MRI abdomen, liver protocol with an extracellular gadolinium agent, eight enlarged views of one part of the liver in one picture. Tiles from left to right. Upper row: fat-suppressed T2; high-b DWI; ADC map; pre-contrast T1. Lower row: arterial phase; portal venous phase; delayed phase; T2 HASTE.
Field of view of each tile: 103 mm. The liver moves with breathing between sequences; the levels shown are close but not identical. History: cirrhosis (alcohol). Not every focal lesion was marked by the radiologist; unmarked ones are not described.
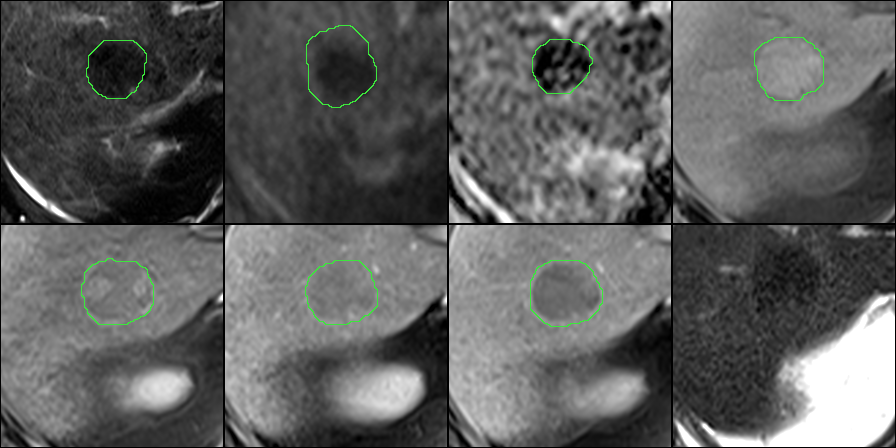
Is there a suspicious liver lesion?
There is a 34 mm segment 5 lesion. It is darker than the liver on T2. It can be seen on high b-value diffusion. It can be seen on the ADC map. It is hyperintense on pre-contrast T1. It is about isointense to the liver in the arterial phase. It washes out in the portal venous phase. It shows washout in the delayed phase. The radiologist also recorded an enhancing capsule. Arterial phase hyperenhancement was recorded for this lesion but is not obvious on these views.
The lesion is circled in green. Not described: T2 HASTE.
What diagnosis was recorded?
34 mm lesion in segment 5. Further features on the exam: nodule-in-nodule architecture and fat in the lesion. LI-RADS category LR-5 (definitely HCC). Biopsy showed well differentiated hepatocellular carcinoma.